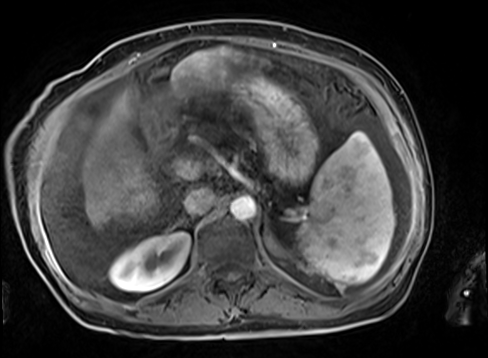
MRI of the liver, axial image.
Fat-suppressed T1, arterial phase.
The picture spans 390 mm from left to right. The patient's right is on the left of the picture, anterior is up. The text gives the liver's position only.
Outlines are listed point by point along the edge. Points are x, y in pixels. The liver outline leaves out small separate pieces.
The liver's border passes through (121, 90) (134, 102) (134, 126) (149, 170) (152, 204) (148, 208) (142, 210) (113, 215) (98, 223) (91, 220) (85, 203) (83, 184) (84, 146) (94, 128) (104, 116) (107, 107). A separate part of the liver in this plane: (221, 46) (231, 49) (235, 53) (237, 61) (228, 71) (228, 74) (221, 85) (210, 87) (190, 87) (184, 89) (177, 84) (173, 77) (173, 72) (180, 57).